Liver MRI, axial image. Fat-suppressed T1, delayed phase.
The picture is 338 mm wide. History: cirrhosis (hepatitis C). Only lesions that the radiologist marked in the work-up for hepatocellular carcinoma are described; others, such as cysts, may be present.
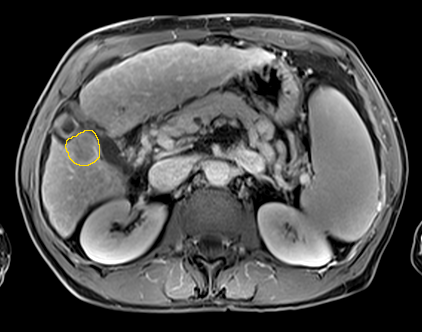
Findings: This image shows a 29 mm segment V lesion. It shows washout in the delayed phase and is bordered by an enhancing capsule.
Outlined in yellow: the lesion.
Impression: With all sequences, the radiologist's category is LI-RADS category LR-5 (definitely HCC). Biopsy showed well differentiated hepatocellular carcinoma.